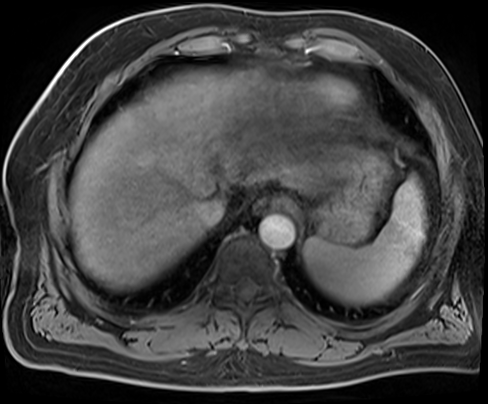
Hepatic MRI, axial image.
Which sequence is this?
T1 fat-sat after contrast, arterial phase.
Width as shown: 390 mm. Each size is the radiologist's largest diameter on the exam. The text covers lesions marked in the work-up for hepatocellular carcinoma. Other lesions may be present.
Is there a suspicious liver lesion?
A 15 mm lesion in segment 8 is seen. It is brighter than the liver in the arterial phase. This slice passes off its center.
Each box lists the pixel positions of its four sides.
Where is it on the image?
Position of the lesion: left=144, top=153, right=153, bottom=163.
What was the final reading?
Reading of the full exam: LR-3, intermediate probability of malignancy. Recorded as a presumed dysplastic nodule; not diagnosed as HCC.